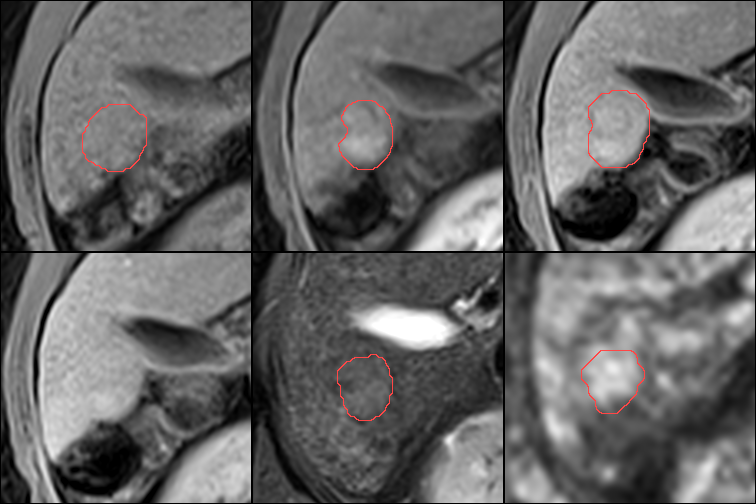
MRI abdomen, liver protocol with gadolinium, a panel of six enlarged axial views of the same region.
Top row, left to right: pre-contrast T1; arterial phase; portal venous phase. Bottom row: delayed phase; fat-suppressed T2; high-b DWI.
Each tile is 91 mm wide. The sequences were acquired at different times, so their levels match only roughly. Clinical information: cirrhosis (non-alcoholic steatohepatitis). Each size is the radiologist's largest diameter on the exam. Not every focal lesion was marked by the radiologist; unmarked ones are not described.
Findings: This image shows a 30 mm segment V lesion. It has nearly the same signal as the liver on pre-contrast T1. It enhances more than the liver in the arterial phase. It shows no washout in the portal venous phase. It is mildly hyperintense on T2. It is hyperintense on high b-value diffusion.
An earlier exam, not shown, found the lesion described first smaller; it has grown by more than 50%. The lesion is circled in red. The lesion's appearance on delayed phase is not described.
Summary: 30 mm lesion in segment V. Major LI-RADS features recorded: arterial phase hyperenhancement, an enhancing capsule and threshold growth. LI-RADS LR-5. Biopsy: well differentiated hepatocellular carcinoma.